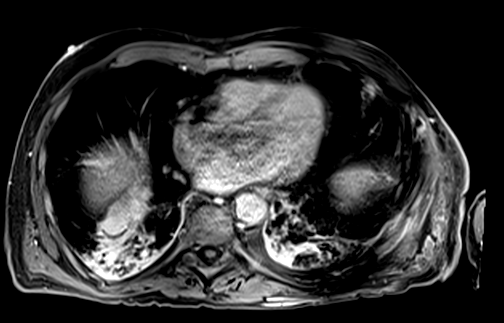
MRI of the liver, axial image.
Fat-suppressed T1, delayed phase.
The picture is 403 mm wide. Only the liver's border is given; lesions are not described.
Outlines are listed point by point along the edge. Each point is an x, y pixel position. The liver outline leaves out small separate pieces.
Liver outline: 115,138 137,138 145,146 148,151 147,182 142,192 131,202 128,209 121,217 118,219 102,219 96,216 85,205 85,202 81,198 81,190 79,188 79,167 84,158 91,151.